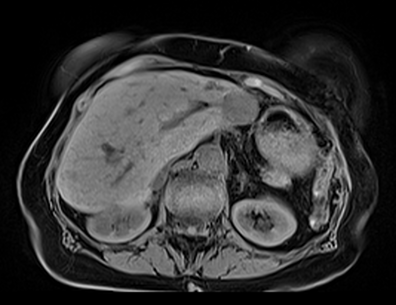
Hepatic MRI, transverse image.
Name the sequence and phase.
Fat-suppressed T1 before contrast.
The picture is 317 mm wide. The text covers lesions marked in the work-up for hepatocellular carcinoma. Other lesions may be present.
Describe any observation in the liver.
This image shows a 32 mm observation in the liver. It has low signal on pre-contrast T1.
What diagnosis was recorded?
Reading of the full exam: LR-5 (definitely HCC). Biopsy showed moderately differentiated hepatocellular carcinoma.